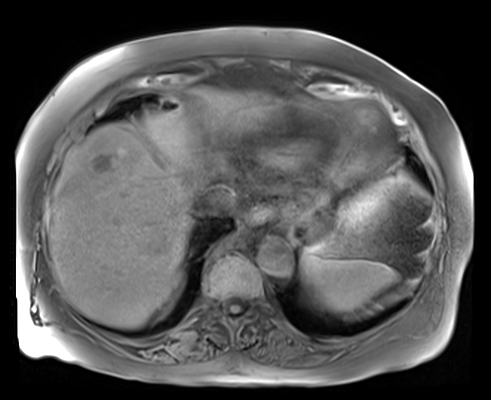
Hepatic MRI, transverse image.
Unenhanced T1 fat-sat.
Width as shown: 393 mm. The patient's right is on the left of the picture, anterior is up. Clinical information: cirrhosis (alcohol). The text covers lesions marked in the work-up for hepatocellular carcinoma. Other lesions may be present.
Reading: A 57 mm segment VIII mass is seen. It is about isointense to the liver on pre-contrast T1.